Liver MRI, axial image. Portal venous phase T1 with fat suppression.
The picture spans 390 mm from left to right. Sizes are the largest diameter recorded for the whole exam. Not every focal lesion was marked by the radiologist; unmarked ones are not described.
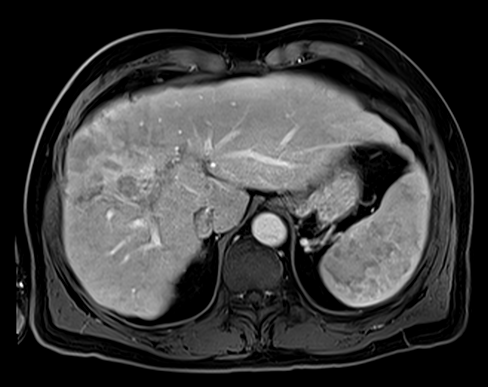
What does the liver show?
Lesion of 70 mm in segment 8. It has nearly the same signal as the liver in the portal venous phase. It is cut away from its widest part here. An enhancing capsule in the portal venous phase was recorded for this lesion. Washout in the portal venous phase was recorded for this lesion and is subtle at most on this image.
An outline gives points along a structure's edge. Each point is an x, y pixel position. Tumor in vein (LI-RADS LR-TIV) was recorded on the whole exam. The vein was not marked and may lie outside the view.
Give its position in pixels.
Outline of the lesion: 134,151 142,151 153,162 156,169 149,193 140,199 124,198 113,193 104,184 102,172 102,164 109,157.
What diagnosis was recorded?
Recorded diagnosis: HCC.